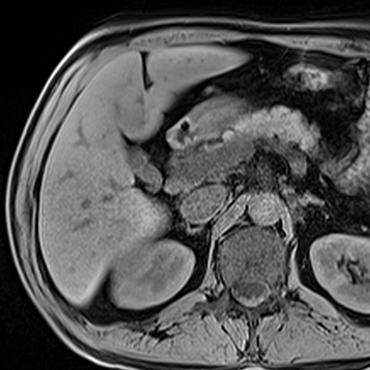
Hepatic MRI with gadolinium, one level of the liver on eight sequences.
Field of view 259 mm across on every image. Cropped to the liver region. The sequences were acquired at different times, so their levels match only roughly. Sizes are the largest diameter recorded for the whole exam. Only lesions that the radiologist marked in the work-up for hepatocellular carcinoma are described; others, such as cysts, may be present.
(1/8) Fat-suppressed T1 before contrast.
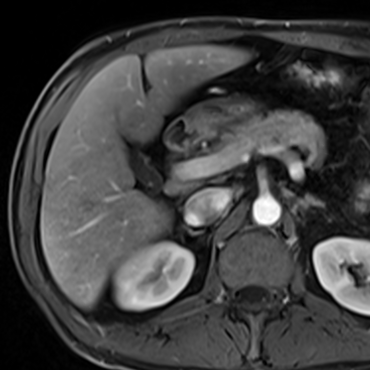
(2/8) Arterial phase T1 with fat suppression.
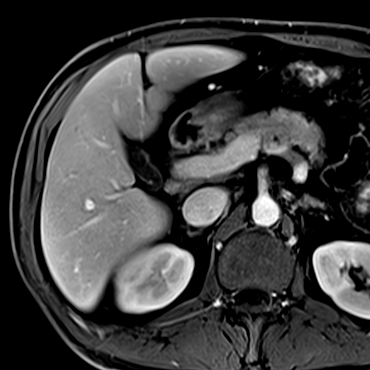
(3/8) Portal venous phase T1 with fat suppression.
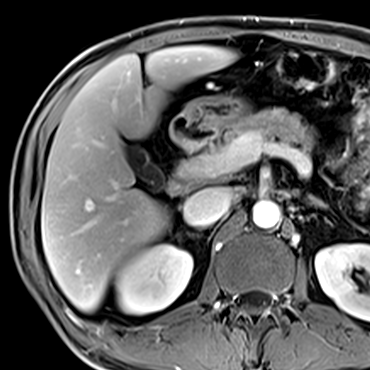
(4/8) Delayed phase T1 with fat suppression.
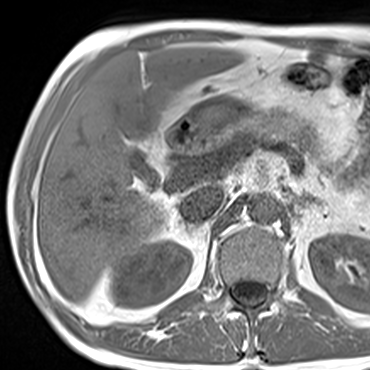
(5/8) T1 in-phase.
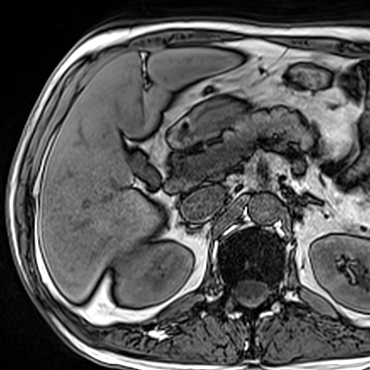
(6/8) Opposed-phase T1.
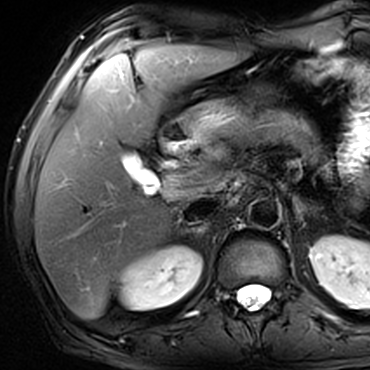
(7/8) T2 with fat suppression.
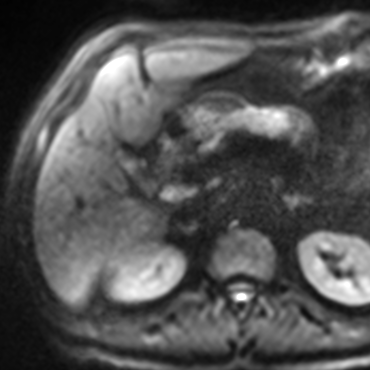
(8/8) Diffusion-weighted, high b-value, b800.
Conclusion: No HCC was found on this exam. Known cirrhosis.